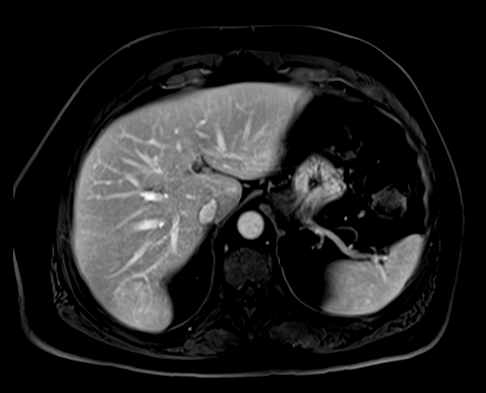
Liver MRI, transverse image.
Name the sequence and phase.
Fat-suppressed T1, delayed phase.
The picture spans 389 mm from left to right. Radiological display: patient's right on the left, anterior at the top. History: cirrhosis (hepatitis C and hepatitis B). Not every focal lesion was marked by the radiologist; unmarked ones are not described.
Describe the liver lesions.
There is a mass of 50 mm in segments 6 and 7. It does not wash out in the delayed phase. It is cut away from its widest part here. An enhancing capsule in the delayed phase was recorded for this lesion.
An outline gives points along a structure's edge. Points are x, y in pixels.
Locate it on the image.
Outline of the mass: 128,286 140,286 150,297 153,312 144,321 126,321 115,313 115,299 117,295.